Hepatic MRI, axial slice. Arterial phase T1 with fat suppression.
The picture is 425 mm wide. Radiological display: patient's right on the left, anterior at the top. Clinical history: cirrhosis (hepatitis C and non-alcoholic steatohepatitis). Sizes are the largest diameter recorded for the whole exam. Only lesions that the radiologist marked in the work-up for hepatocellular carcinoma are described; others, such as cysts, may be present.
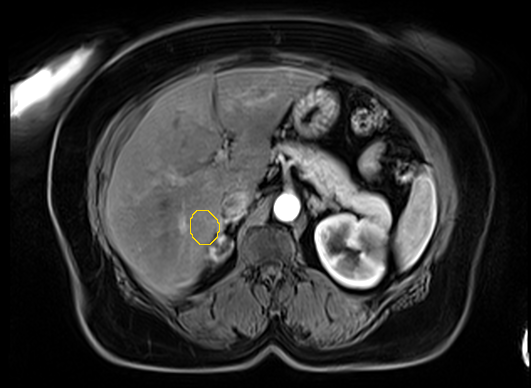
Findings: 30 mm segment 7 mass. It enhances slightly more than the liver in the arterial phase.
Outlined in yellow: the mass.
Conclusion: On the whole exam it was read as LI-RADS LR-5. Biopsy: well differentiated hepatocellular carcinoma.